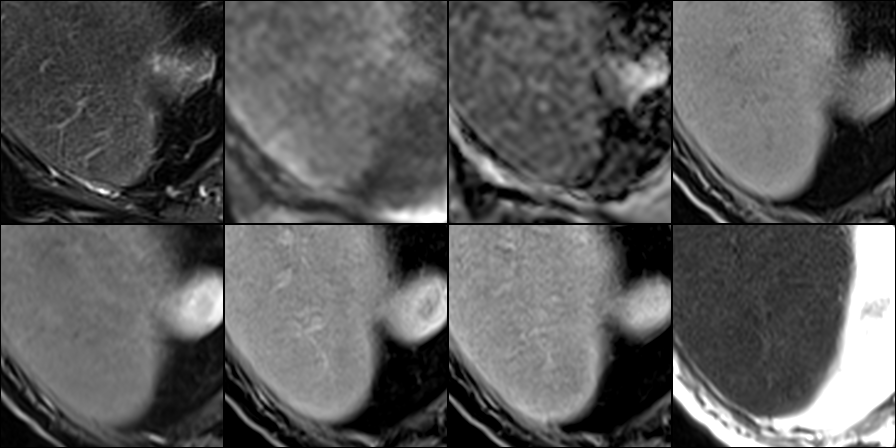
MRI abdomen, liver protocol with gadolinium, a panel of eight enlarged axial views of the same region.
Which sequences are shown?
Tiles from left to right. Upper row: fat-suppressed T2; high-b DWI; ADC map; pre-contrast T1. Lower row: arterial phase; portal venous phase; delayed phase; T2 HASTE.
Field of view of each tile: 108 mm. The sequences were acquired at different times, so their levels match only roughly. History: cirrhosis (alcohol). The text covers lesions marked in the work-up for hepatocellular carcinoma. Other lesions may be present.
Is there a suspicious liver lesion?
This patient had no HCC.